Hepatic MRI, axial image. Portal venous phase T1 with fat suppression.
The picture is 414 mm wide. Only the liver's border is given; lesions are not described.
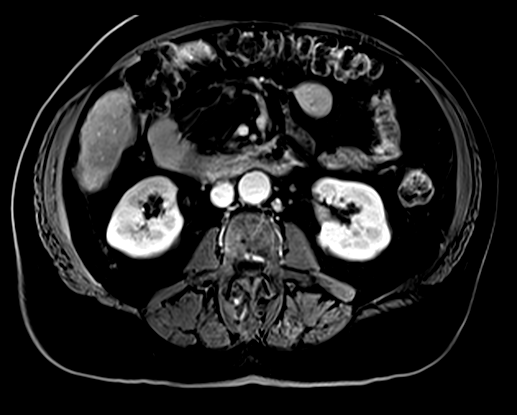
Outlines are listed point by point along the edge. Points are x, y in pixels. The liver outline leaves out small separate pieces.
The outline of the liver runs through 112,90 124,91 125,103 130,110 129,125 127,127 124,144 117,158 106,170 89,171 82,163 82,138 84,136 85,126 97,105.